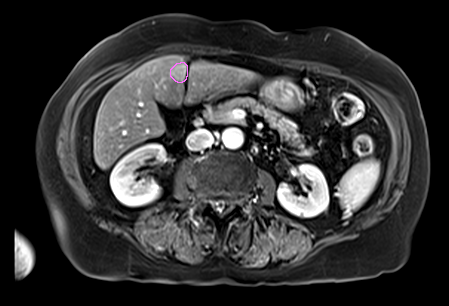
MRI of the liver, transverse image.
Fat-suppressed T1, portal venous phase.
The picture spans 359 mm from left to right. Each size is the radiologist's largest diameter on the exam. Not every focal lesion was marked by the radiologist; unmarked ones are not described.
Description: There is a 1.4 cm nodule in segment IV. It is brighter than the liver in the portal venous phase. The radiologist also recorded an enhancing capsule in the portal venous phase. Washout in the portal venous phase was recorded for this lesion but is not obvious on this image.
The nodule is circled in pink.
Conclusion: On the whole exam it was read as LR-5, definitely HCC. Biopsy: well differentiated hepatocellular carcinoma.